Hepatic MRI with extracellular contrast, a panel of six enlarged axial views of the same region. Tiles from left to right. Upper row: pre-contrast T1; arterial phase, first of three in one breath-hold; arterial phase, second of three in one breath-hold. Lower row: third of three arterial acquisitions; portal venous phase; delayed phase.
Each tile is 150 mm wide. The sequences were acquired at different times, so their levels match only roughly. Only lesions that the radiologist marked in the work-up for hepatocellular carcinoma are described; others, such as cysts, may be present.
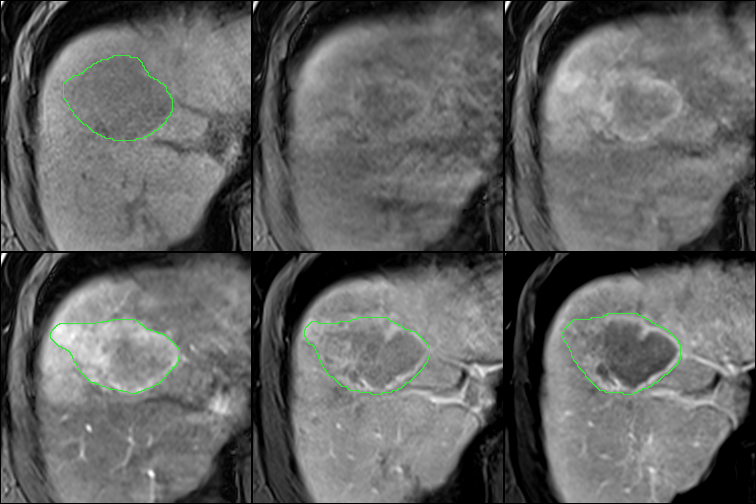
A 70 mm lesion in segment 8 is seen. It is hypointense on pre-contrast T1. It is hyperenhancing in the arterial phase. It is darker than the liver in the portal venous phase (washout) and is bordered by an enhancing capsule. It washes out in the delayed phase.
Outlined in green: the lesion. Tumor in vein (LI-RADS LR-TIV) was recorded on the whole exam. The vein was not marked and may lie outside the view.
Also recorded: mosaic architecture, blood products in the lesion and necrosis. Recorded as hepatocellular carcinoma.